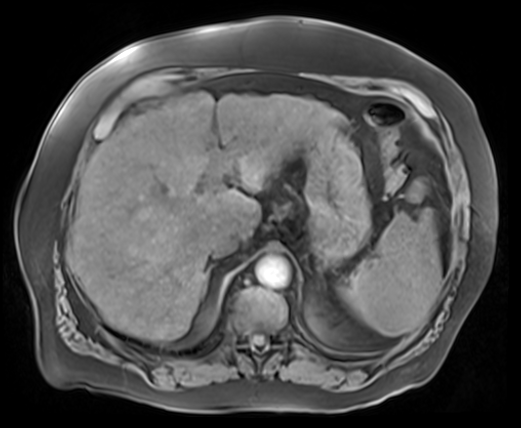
Hepatic MRI, axial slice.
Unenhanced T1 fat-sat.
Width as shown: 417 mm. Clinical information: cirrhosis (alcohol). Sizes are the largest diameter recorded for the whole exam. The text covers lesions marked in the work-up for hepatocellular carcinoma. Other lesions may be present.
Findings: This image shows a segment V lesion. It is brighter than the liver on pre-contrast T1.
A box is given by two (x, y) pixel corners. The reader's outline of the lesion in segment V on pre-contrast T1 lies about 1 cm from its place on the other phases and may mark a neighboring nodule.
Position of the lesion: (139, 209)-(149, 219).